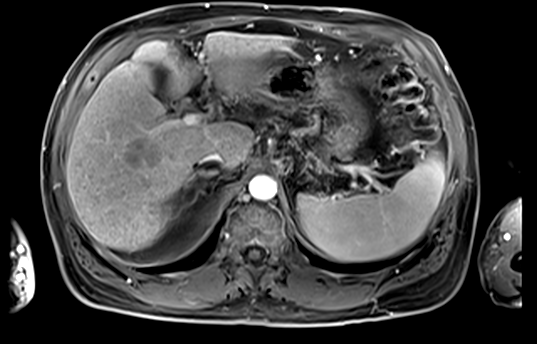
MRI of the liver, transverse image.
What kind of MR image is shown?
Fat-suppressed T1, delayed phase.
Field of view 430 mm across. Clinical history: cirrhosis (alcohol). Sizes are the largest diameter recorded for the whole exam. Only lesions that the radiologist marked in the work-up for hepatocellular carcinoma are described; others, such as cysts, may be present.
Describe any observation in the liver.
A 34 mm lesion in segment V is seen. It is darker than the liver in the delayed phase (washout). The radiologist also recorded an enhancing capsule in the delayed phase.
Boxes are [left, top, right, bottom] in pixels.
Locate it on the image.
The lesion lies within [122, 136, 162, 168].
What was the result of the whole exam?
On the whole exam it was read as LR-5, definitely HCC. Tissue diagnosis: well differentiated HCC.